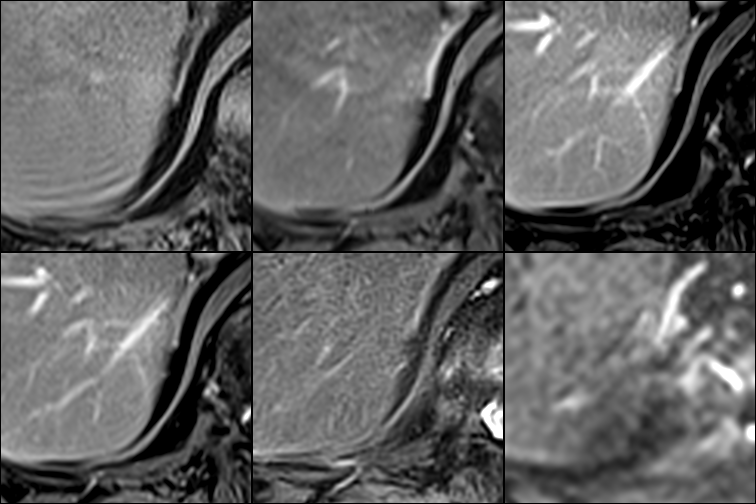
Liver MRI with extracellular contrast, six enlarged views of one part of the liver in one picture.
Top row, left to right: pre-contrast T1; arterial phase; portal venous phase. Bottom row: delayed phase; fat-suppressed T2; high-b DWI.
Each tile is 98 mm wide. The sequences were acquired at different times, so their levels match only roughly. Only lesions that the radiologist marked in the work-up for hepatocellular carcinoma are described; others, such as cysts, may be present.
IMPRESSION: This patient had no HCC. Chronic liver disease without cirrhosis.